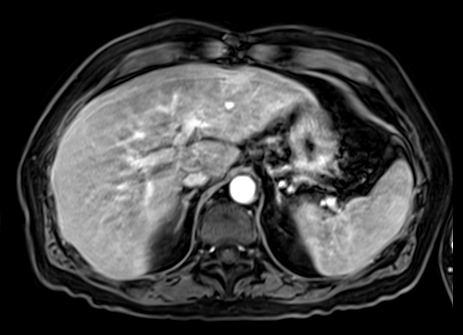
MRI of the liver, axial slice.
Fat-suppressed T1, portal venous phase.
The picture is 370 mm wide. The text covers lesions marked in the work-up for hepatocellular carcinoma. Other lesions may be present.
- Findings: A lesion in segments 2 and 4 is seen. It is darker than the liver in the portal venous phase (washout) and has an enhancing capsule.
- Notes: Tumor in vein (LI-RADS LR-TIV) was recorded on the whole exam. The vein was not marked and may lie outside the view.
- Impression: Tissue diagnosis: well differentiated HCC.